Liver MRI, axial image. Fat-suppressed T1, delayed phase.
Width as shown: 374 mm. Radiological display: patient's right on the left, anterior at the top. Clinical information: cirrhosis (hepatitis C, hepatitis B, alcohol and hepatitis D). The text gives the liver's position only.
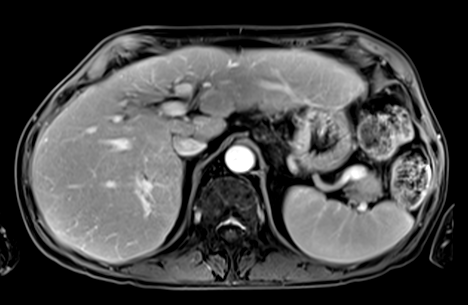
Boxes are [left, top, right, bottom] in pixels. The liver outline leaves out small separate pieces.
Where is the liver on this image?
The liver lies within [29, 46, 359, 261].